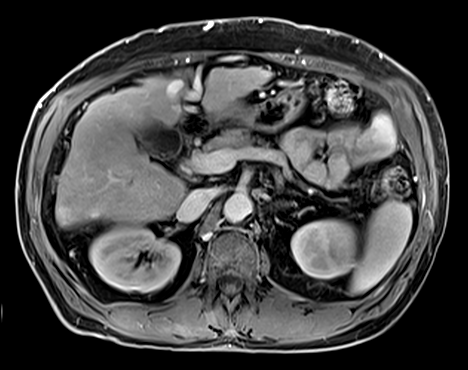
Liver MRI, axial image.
Fat-suppressed T1, portal venous phase.
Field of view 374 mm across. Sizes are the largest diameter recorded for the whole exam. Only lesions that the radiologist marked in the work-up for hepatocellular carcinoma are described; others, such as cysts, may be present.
FINDINGS: There is a 10 mm lesion in segment VI. It remains hyperintense to the liver in the portal venous phase without washout and shows no capsule.
Impression: Reading of the full exam: LR-2, probably benign. Final label: hemangioma.